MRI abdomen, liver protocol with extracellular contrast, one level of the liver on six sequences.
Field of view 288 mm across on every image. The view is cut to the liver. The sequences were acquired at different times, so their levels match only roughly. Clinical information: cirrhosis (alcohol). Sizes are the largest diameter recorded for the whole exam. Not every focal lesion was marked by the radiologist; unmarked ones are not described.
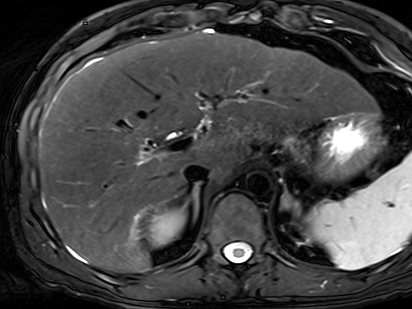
Image 1 of 6: Fat-suppressed T2.
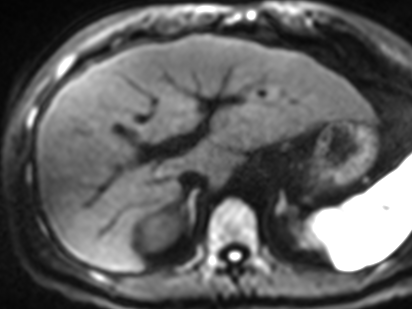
Image 2 of 6: Diffusion-weighted, high b-value (b = 800 s/mm²).
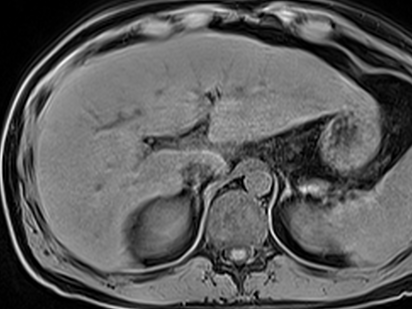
Image 3 of 6: Fat-suppressed T1 before contrast.
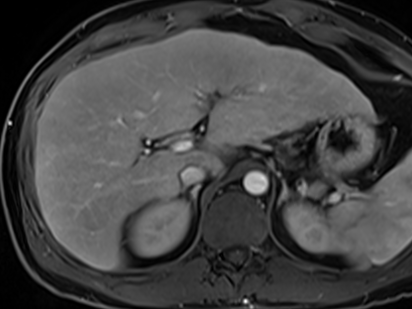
Image 4 of 6: Early post-contrast T1 with fat suppression.
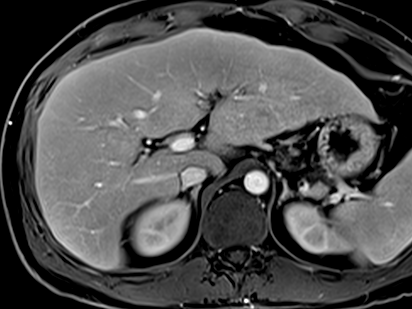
Image 5 of 6: Portal venous phase T1 with fat suppression.
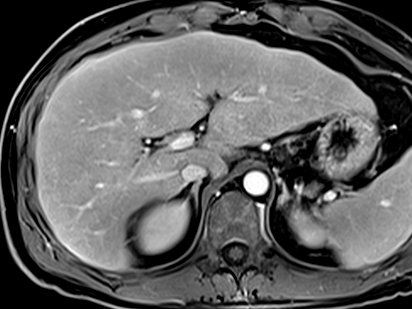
Image 6 of 6: Delayed phase T1 with fat suppression.
{"impression": "No hepatocellular carcinoma was diagnosed in this patient."}